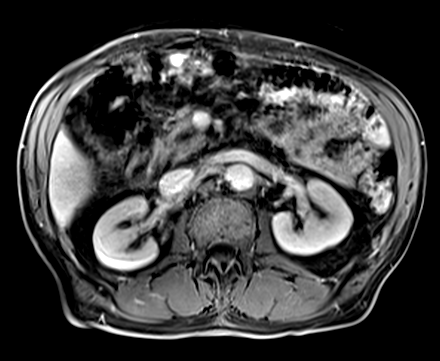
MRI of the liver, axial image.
T1 fat-sat after contrast, delayed phase.
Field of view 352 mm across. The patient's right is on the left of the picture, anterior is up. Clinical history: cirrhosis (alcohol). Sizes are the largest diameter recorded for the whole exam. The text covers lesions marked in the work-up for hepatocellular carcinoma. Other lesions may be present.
This image shows an observation of 3.0 cm in segment 5. It is darker than the liver in the delayed phase (washout) and shows no capsule. This slice passes off its center.
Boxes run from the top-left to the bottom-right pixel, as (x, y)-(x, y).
Position of the observation: (80, 170)-(91, 187).